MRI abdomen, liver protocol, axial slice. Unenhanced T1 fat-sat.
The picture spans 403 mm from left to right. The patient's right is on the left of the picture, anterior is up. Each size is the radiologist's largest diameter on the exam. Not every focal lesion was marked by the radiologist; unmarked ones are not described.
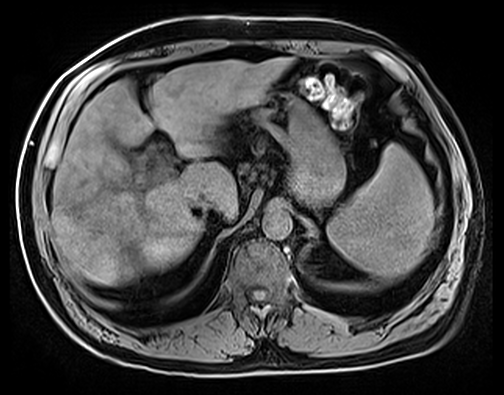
{"impression": "This patient had no HCC. The liver is cirrhotic."}